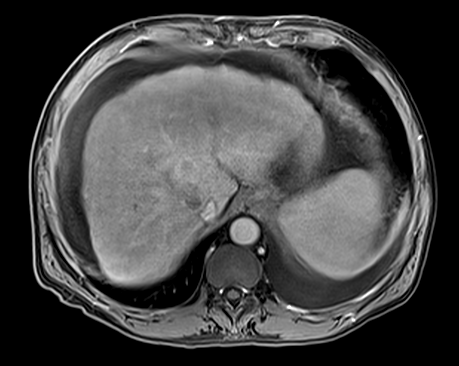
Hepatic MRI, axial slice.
T1 fat-sat after contrast, portal venous phase.
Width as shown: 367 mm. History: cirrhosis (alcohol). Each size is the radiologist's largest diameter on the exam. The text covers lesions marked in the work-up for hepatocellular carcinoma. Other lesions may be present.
Reading: Lesion of 24 mm in segment 8. It has nearly the same signal as the liver in the portal venous phase and is bordered by an enhancing capsule. The radiologist also recorded washout in the portal venous phase, which is at most subtle on this image. 28 mm lesion in segment 8. It is darker than the liver in the portal venous phase. It is cut away from its widest part here. The radiologist also recorded an enhancing capsule in the portal venous phase.
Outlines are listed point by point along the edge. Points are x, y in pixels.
Outline of the 24 mm lesion in segment 8: 185,160 192,161 197,169 197,178 192,183 182,180 178,174 179,163. The outline of the 28 mm lesion in segment 8 runs through 182,187 194,188 200,202 200,205 197,208 193,208 188,205 186,200 181,196.